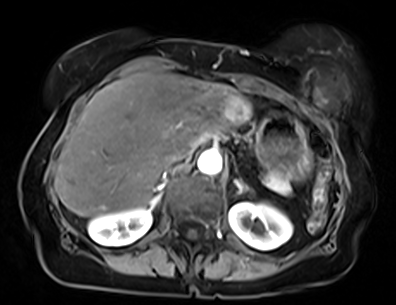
Liver MRI, axial image.
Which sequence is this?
Arterial phase T1 with fat suppression.
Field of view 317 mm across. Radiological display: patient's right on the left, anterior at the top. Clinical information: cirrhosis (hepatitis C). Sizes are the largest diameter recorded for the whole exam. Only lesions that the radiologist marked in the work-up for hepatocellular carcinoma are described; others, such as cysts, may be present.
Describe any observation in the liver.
This image shows a 32 mm lesion in the liver. It shows arterial phase hyperenhancement. This slice passes off its center.
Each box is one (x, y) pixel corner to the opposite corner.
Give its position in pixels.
The lesion lies within (226, 99) to (251, 125).
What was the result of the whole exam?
With all sequences, the radiologist's category is LI-RADS category LR-5 (definitely HCC). Biopsy: moderately differentiated hepatocellular carcinoma.